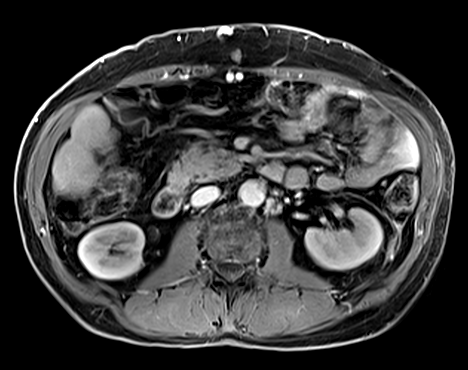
MRI abdomen, liver protocol, axial image.
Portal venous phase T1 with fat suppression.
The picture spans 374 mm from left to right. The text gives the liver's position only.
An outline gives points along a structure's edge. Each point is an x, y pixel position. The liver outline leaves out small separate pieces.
Liver outline: 94,106 99,108 107,117 108,123 105,130 108,134 113,136 113,145 108,150 97,145 91,149 91,159 95,166 95,172 93,178 86,187 74,191 62,190 57,186 54,180 56,161 66,144 74,139 74,126 77,118 87,108 92,108.